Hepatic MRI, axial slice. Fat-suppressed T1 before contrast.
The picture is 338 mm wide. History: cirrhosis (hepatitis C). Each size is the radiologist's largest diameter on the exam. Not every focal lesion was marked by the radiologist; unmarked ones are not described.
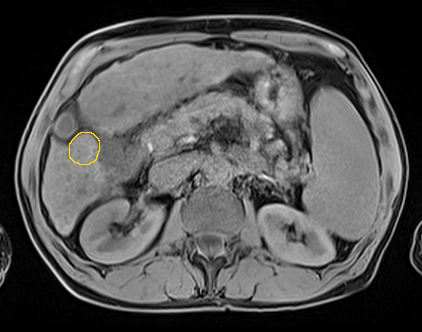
Findings: 2.9 cm segment V observation. It is about isointense to the liver on pre-contrast T1.
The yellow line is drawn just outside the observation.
Impression: With all sequences, the radiologist's category is LR-5 (definitely HCC). Biopsy showed well differentiated hepatocellular carcinoma.